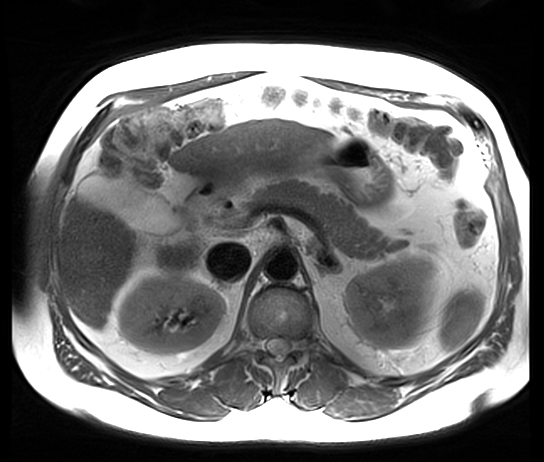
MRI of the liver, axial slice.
T2, fat suppression incomplete.
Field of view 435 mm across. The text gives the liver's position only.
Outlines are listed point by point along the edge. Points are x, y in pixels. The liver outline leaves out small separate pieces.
The outline of the liver runs through 71,202 95,204 116,215 127,224 127,228 134,242 134,261 130,268 128,277 115,296 112,306 108,312 107,319 101,330 93,330 74,315 64,298 64,266 62,264 61,255 61,225 64,214. Another part of it: 249,120 296,121 298,123 305,123 309,126 319,126 328,131 330,135 317,140 313,144 305,145 290,162 280,166 226,167 211,174 187,174 182,171 177,171 173,167 171,161 175,152 184,146 190,145 194,141 208,140 236,123. A separate part of the liver in this plane: 173,246 188,247 192,249 197,256 196,262 189,263 181,271 170,271 163,266 158,266 158,258 160,254 164,252 167,247.